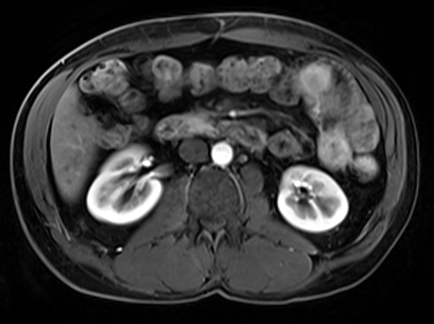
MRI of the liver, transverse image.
Arterial phase T1 with fat suppression.
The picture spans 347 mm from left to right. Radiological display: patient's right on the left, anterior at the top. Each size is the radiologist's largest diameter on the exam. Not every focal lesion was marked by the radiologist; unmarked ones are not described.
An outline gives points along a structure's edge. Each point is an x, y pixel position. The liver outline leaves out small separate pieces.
The outline of the liver runs through 73,85 77,91 77,106 83,117 92,127 91,142 93,146 93,157 82,178 76,195 72,199 69,199 63,193 57,178 53,158 53,134 61,102.